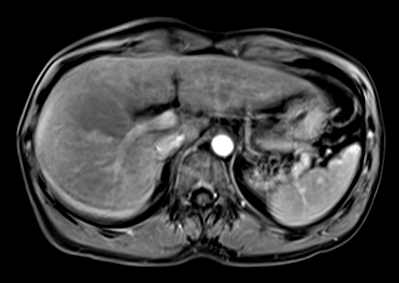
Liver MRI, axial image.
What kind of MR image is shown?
Delayed phase T1 with fat suppression.
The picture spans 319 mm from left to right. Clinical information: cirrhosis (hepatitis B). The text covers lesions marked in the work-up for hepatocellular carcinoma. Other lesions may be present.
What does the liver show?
A lesion of 18 mm in segment 3 is seen. It is darker than the liver in the delayed phase (washout). An enhancing capsule in the delayed phase was recorded for this lesion.
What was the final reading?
With all sequences, the radiologist's category is LR-5 (definitely HCC). Tissue diagnosis: moderately differentiated HCC.